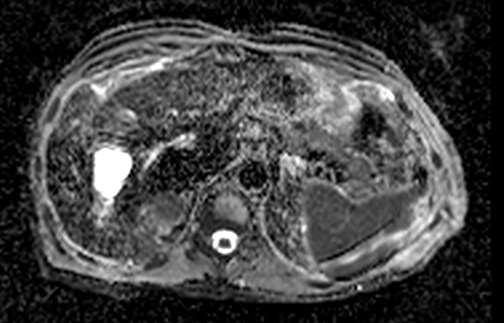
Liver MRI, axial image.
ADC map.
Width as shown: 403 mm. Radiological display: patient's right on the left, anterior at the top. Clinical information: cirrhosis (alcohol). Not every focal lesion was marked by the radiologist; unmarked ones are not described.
There is a 3.5 cm segment VII observation. It has a higher ADC than the liver. It is cut away from its widest part here.
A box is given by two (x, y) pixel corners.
Bounding box of the observation: (154, 193)-(183, 219). Reading of the full exam: LR-5 (definitely HCC). Tissue diagnosis: well differentiated HCC.